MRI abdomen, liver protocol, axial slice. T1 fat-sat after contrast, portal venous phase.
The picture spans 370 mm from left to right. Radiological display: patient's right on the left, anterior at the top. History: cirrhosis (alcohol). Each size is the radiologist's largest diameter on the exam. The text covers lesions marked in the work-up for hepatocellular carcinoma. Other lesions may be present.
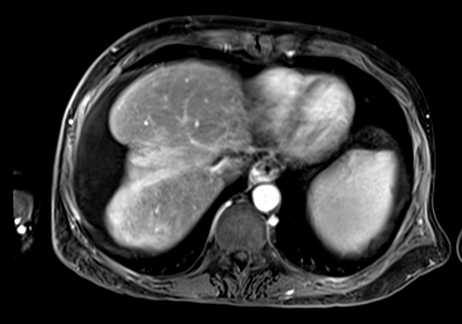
No HCC was found on this exam.